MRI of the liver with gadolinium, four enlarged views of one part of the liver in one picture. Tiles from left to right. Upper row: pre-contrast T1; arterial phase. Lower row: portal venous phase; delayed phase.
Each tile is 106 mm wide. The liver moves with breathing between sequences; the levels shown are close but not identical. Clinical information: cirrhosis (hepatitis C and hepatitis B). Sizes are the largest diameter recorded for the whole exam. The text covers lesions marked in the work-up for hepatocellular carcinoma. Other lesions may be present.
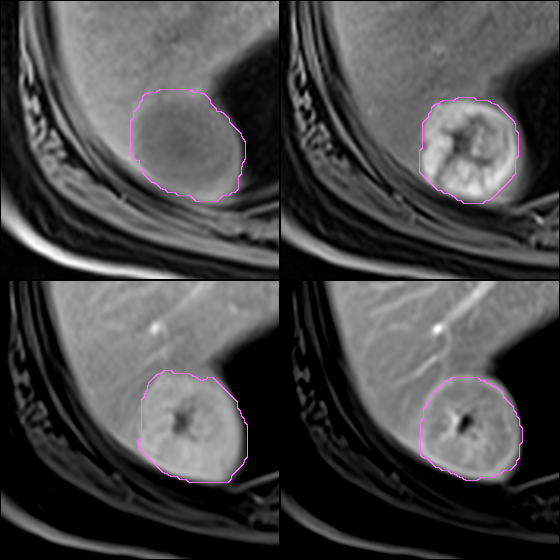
Description: There is a 5.0 cm lesion in segments VI and VII. It is hypointense on pre-contrast T1. It enhances more than the liver in the arterial phase. It stays brighter than the liver in the portal venous phase (no washout). It shows no washout in the delayed phase and has an enhancing capsule.
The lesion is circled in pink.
Conclusion: 5.0 cm lesion in segments VI and VII. Also recorded: necrosis. LR-5, definitely HCC. HCC by imaging criteria.